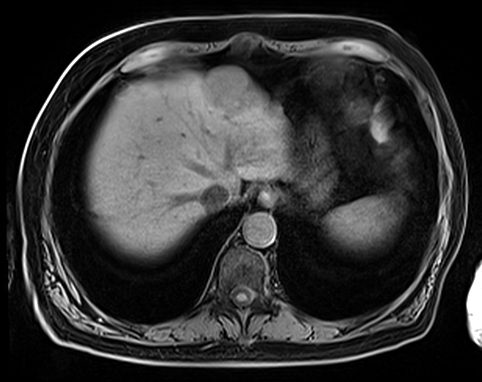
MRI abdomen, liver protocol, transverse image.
Unenhanced T1 fat-sat.
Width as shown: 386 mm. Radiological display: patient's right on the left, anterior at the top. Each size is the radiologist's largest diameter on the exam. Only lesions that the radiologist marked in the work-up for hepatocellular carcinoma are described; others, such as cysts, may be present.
Mass of 62 mm in segments 2 and 3. It is darker than the liver on pre-contrast T1. It is cut away from its widest part here. With all sequences, the radiologist's category is LI-RADS LR-5. Diagnosed as hepatocellular carcinoma on imaging.